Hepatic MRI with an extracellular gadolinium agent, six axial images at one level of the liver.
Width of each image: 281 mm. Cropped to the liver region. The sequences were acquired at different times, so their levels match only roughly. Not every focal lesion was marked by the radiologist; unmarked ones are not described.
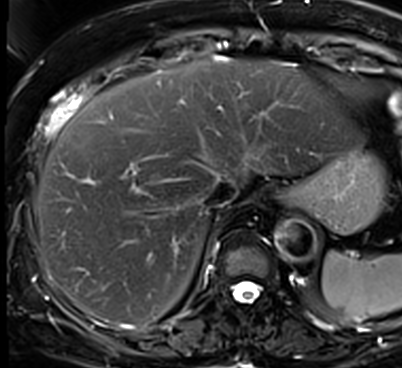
(1/6) T2 with fat suppression.
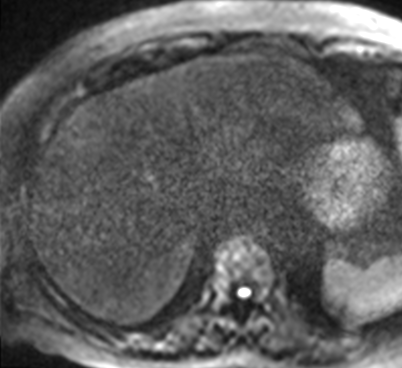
(2/6) DWI at high b-value, b800. The observation of 12 mm in segment 6 cannot be told from the liver on high b-value diffusion.
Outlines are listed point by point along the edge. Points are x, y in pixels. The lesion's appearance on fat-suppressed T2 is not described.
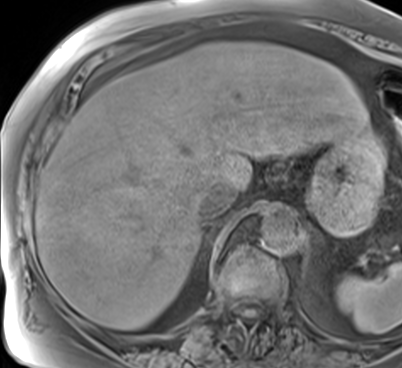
(3/6) Pre-contrast T1 with fat suppression. The observation in segment 6 is visible on pre-contrast T1. The outline of the observation in segment 6 runs through 190,243 193,244 193,251 189,253 186,251 186,245.
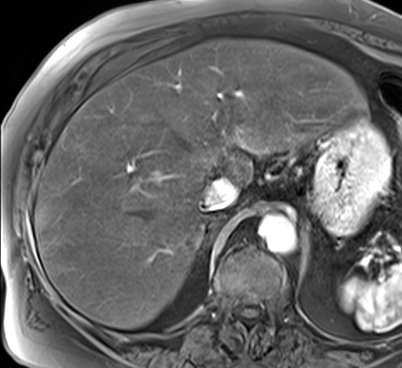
(4/6) T1 fat-sat after contrast, arterial phase. The observation in segment 6 has nearly the same signal as the liver in the arterial phase. Outline of the observation in segment 6: 190,238 195,245 195,252 193,253 189,250 189,247 186,244 186,240.
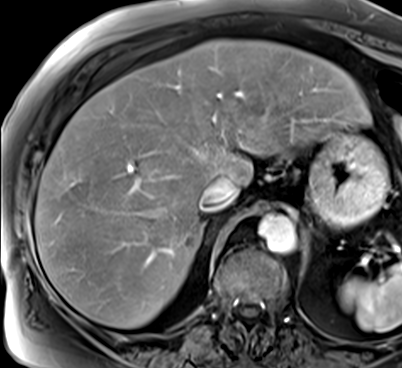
(5/6) Fat-suppressed T1, portal venous phase. The observation in segment 6 washes out in the portal venous phase and has an enhancing capsule. Outline of the observation in segment 6: 189,235 195,237 193,241 193,249 186,249 184,245 184,239.
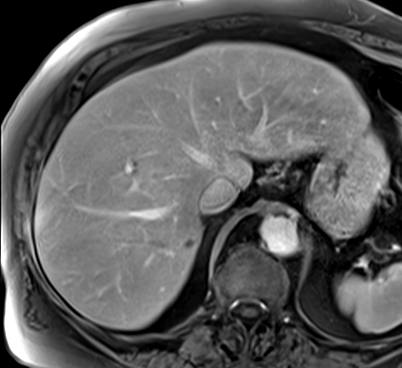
(6/6) Delayed phase T1 with fat suppression. The observation in segment 6 is darker than the liver in the delayed phase (washout). The outline of the observation in segment 6 runs through 188,238 192,238 195,242 193,247 186,247 186,240.
- Findings: The radiologist also recorded arterial phase hyperenhancement, which is hard to see on these images.
- Impression: 12 mm segment 6 observation. Major LI-RADS features recorded: arterial phase hyperenhancement, washout and an enhancing capsule. Also recorded: fat in the lesion. LR-5, definitely HCC. HCC by imaging criteria. Also in view: an observation of 13 mm in segment 8 (LR-5, HCC by imaging).